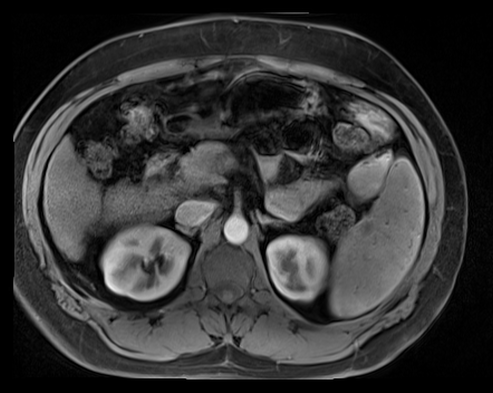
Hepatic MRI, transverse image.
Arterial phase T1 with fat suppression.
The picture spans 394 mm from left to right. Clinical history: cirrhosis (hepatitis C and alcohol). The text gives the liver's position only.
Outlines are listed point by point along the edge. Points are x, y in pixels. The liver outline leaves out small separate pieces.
The outline of the liver runs through 69,140 73,143 85,176 103,207 96,215 93,223 87,231 77,239 66,237 55,228 45,212 42,202 43,178 57,150.